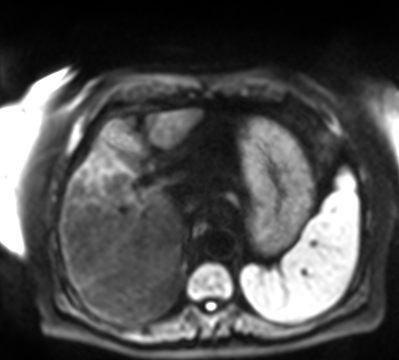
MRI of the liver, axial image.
DWI at high b-value (b = 600).
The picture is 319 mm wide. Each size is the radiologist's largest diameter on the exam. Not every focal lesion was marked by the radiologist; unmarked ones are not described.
IMPRESSION: No hepatocellular carcinoma was diagnosed in this patient. The liver is cirrhotic.